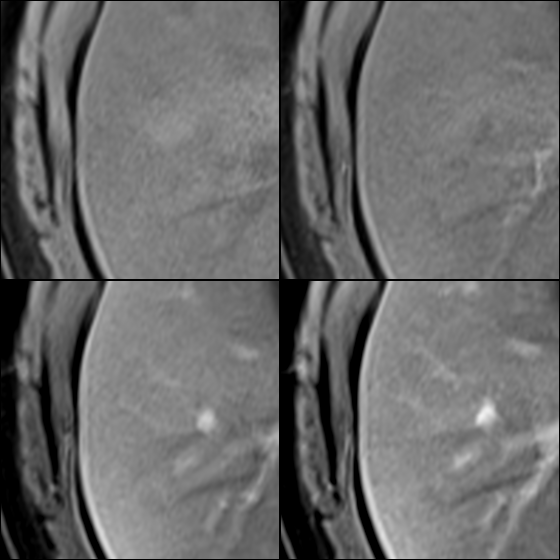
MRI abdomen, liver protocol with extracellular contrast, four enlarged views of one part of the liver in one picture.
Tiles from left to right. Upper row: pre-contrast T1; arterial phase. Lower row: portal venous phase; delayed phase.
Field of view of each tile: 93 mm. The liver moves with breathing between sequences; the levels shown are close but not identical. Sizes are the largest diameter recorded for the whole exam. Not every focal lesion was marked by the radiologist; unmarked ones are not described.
Description: This image shows a 24 mm nodule in segment 5. It is slightly brighter than the liver on pre-contrast T1. It is not visible in the arterial phase, in the portal venous phase or in the delayed phase.
Conclusion: Nodule of 24 mm in segment 5. LR-3, intermediate probability of malignancy. Recorded as a presumed dysplastic nodule; not diagnosed as HCC.